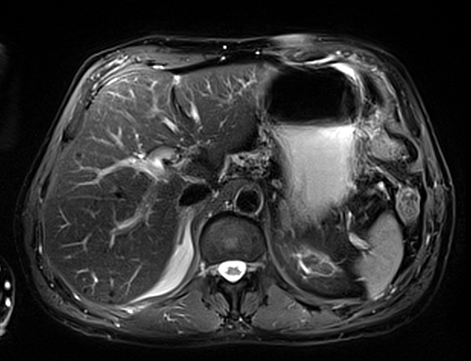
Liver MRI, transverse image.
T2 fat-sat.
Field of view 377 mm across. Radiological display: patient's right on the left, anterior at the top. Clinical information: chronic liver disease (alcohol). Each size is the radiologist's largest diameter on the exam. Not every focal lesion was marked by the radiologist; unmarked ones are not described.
No HCC was found on this exam.